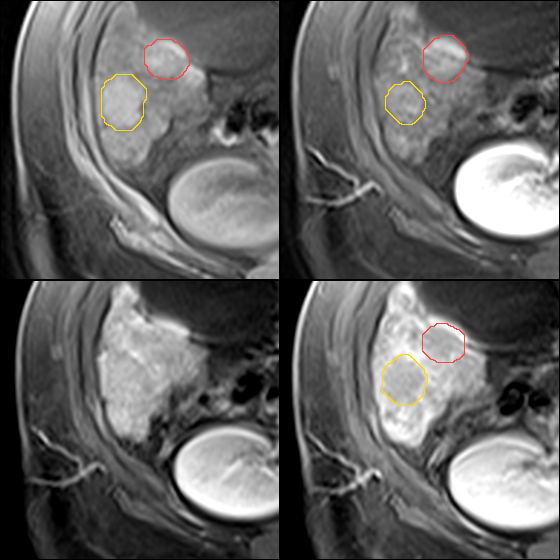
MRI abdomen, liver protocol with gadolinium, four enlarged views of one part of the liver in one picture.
Tiles from left to right. Upper row: pre-contrast T1; arterial phase. Lower row: portal venous phase; delayed phase.
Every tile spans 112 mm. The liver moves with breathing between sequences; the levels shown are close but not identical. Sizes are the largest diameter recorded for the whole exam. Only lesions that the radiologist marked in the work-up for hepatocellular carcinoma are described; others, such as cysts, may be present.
FINDINGS: There is a 2.1 cm segment 6 observation. It is hyperintense on pre-contrast T1. It can be seen in the arterial phase. It shows washout in the delayed phase. It has no correlate in the portal venous phase.
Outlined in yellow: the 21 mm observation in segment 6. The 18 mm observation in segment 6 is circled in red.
Conclusion: 2.1 cm segment 6 observation. Major features: arterial phase hyperenhancement and washout. LR-5, definitely HCC. HCC by imaging criteria. Another marked finding is a 1.8 cm segment 6 observation (LR-5, HCC by imaging).